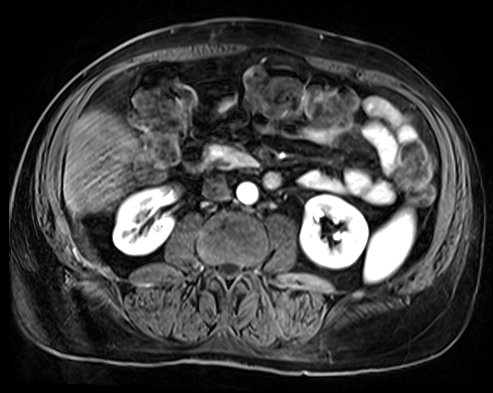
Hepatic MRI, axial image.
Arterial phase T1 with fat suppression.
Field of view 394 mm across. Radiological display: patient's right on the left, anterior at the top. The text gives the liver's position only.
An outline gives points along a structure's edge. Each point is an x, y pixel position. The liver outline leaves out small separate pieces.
Liver outline: 89,113 108,113 118,122 129,141 131,169 128,182 119,190 113,199 100,207 83,211 75,211 66,194 66,171 70,151 77,134 79,123.